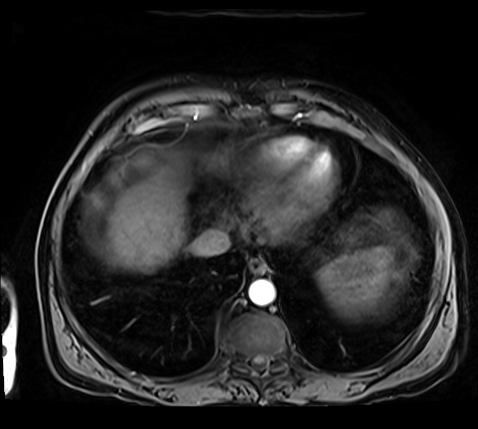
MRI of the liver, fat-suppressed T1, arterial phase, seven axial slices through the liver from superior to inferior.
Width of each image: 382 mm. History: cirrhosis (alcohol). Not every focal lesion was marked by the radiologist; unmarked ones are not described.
1.
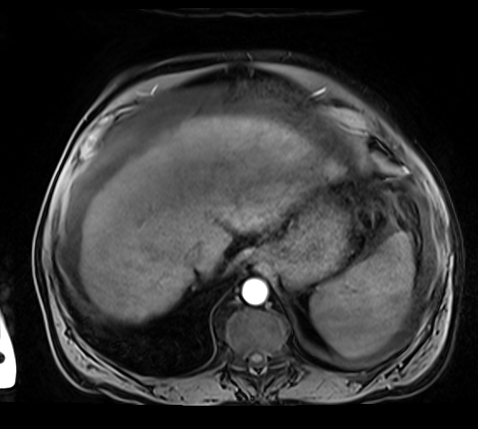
2. A nodule of 15 mm in segment VII is hyperintense in the arterial phase.
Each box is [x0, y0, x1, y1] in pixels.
The nodule lies within [133, 252, 152, 267].
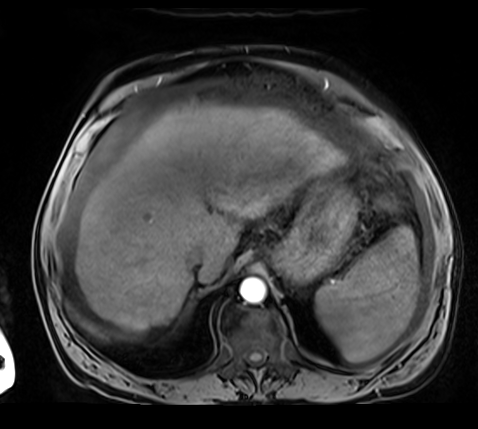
3.
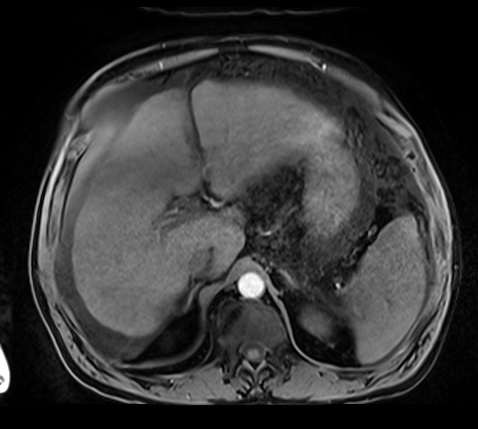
4.
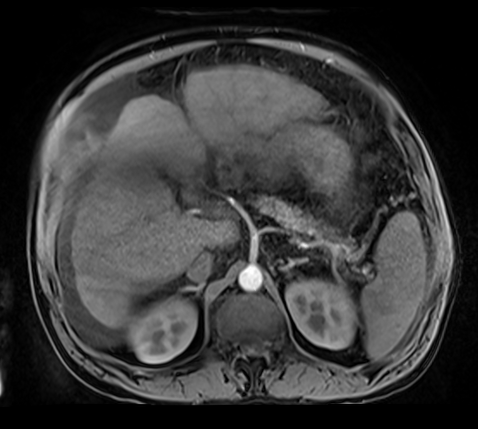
5.
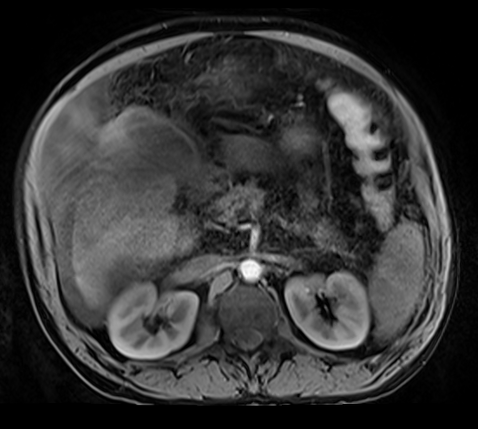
6.
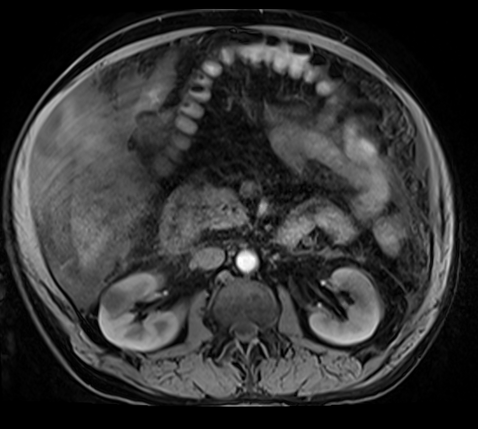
7.
Conclusion: One lesion marked on this exam: 15 mm nodule in segment VII, LR-5, biopsy-proven HCC. Recorded pattern: single tumor; Barcelona criteria: very early stage. The radiologist recorded moderate cirrhotic distortion.